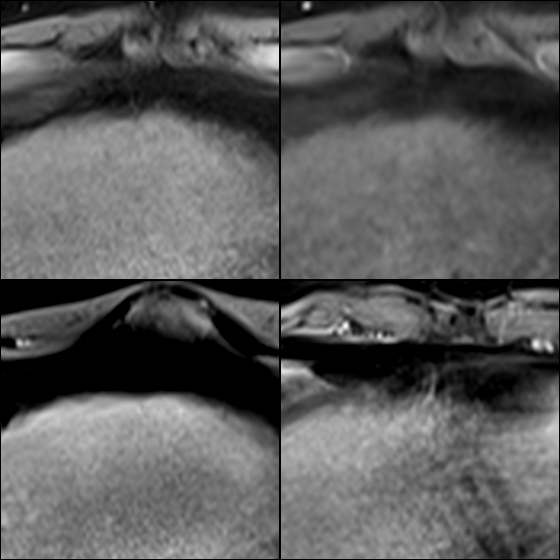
Liver MRI with gadolinium, four enlarged views of one part of the liver in one picture.
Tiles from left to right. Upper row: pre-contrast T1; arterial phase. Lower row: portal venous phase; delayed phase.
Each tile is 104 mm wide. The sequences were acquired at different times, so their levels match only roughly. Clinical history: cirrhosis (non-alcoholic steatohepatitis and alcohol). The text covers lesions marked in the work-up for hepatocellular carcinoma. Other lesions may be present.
Conclusion: No hepatocellular carcinoma was diagnosed in this patient.